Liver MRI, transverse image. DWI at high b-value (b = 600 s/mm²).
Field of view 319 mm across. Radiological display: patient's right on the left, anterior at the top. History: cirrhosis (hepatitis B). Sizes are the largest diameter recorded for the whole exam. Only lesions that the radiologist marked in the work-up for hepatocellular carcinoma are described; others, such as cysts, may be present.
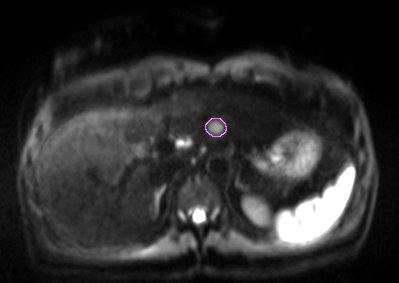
- Findings: A lesion of 1.8 cm in segment 3 is seen. It is much brighter than the liver on high b-value diffusion.
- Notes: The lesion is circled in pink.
- Impression: On the whole exam it was read as LR-5 (definitely HCC). Biopsy showed moderately differentiated hepatocellular carcinoma.